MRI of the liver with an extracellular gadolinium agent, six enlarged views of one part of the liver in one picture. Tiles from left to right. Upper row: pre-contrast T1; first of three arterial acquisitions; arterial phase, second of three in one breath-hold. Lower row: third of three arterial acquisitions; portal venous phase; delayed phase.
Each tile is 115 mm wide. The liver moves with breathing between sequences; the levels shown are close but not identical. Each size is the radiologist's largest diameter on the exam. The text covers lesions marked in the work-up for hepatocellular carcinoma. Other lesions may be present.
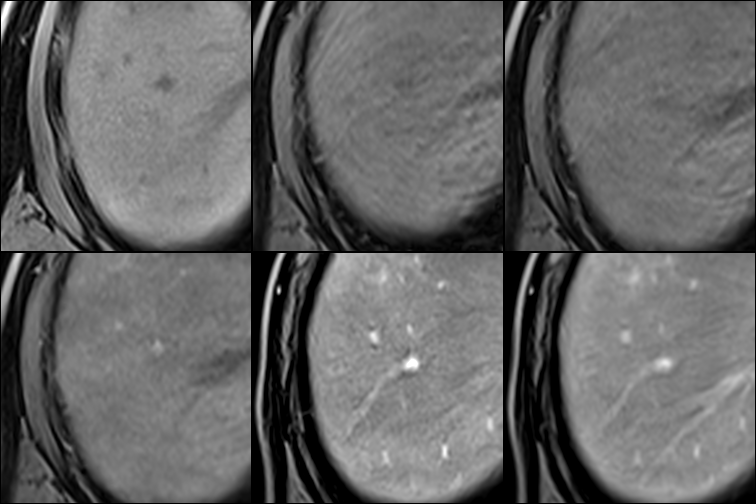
Conclusion: This patient had no HCC. The liver is cirrhotic.